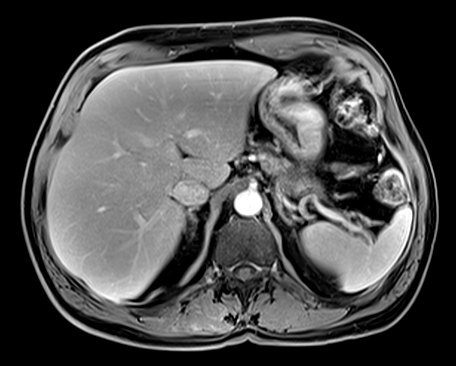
Hepatic MRI, transverse image.
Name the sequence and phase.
Portal venous phase T1 with fat suppression.
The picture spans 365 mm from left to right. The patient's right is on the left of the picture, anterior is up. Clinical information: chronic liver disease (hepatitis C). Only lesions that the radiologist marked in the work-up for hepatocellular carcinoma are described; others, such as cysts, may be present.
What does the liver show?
This patient had no HCC.
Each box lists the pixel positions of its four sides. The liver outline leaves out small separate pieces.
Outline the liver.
The liver lies within left=50, top=62, right=274, bottom=297.